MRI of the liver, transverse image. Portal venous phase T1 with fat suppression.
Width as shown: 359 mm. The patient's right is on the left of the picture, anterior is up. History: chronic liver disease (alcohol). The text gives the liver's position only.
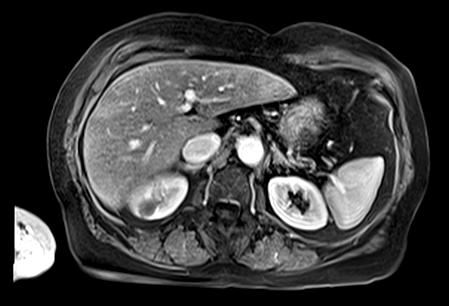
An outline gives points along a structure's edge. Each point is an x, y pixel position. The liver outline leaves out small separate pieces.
The liver's border passes through (169, 59) (183, 59) (196, 63) (222, 63) (224, 65) (243, 66) (266, 74) (279, 75) (294, 87) (293, 93) (291, 96) (286, 98) (254, 105) (244, 110) (235, 111) (233, 113) (221, 113) (215, 119) (216, 125) (212, 132) (211, 142) (202, 145) (190, 153) (180, 167) (172, 175) (167, 177) (162, 184) (145, 196) (137, 200) (132, 200) (126, 205) (119, 207) (111, 206) (99, 196) (93, 187) (84, 161) (84, 130) (87, 126) (90, 111) (96, 104) (99, 96) (115, 77) (144, 63).